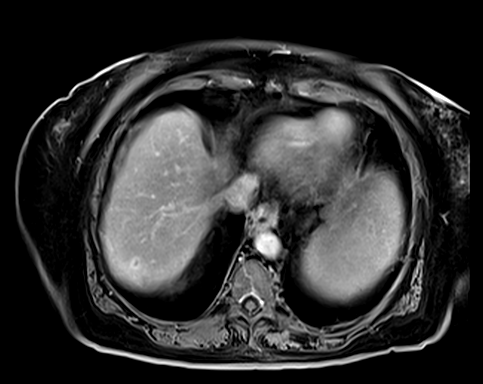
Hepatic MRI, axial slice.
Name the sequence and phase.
Delayed phase T1 with fat suppression.
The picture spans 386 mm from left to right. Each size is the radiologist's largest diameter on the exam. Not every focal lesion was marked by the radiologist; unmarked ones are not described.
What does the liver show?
There is a 1.2 cm segment VII lesion. It stays brighter than the liver in the delayed phase (no washout) and has an enhancing capsule.
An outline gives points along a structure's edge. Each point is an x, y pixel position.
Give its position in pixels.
The outline of the lesion runs through 135,257 138,257 139,262 138,267 133,269 132,259.